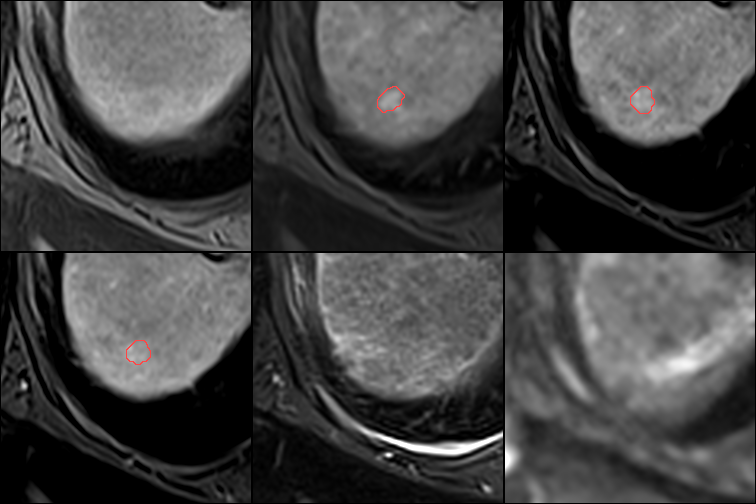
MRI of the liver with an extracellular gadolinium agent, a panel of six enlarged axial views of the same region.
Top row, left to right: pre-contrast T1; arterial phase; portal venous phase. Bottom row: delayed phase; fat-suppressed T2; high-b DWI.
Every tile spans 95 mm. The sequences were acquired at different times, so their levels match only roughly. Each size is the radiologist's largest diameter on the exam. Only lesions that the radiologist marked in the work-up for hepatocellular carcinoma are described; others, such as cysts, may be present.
- Findings: A 1.1 cm lesion in segment 8 is seen. It enhances more than the liver in the arterial phase. It stays brighter than the liver in the portal venous phase (no washout) and has no enhancing capsule. It does not wash out in the delayed phase. It has no correlate on pre-contrast T1, on T2 or on high b-value diffusion. Seen only after contrast and without washout or capsule, it fits nodule-like arterial phase hyperenhancement (NAPH).
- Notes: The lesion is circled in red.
- Impression: Lesion of 1.1 cm in segment 8. LI-RADS category LR-3 (intermediate probability of malignancy). Recorded as a presumed dysplastic nodule; not diagnosed as HCC.